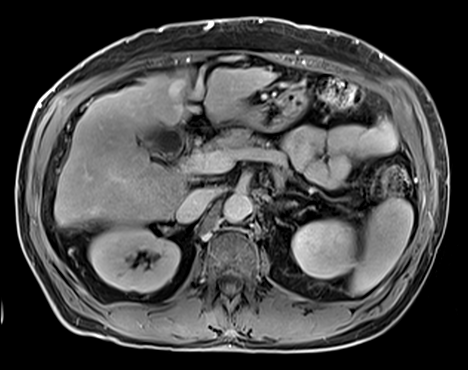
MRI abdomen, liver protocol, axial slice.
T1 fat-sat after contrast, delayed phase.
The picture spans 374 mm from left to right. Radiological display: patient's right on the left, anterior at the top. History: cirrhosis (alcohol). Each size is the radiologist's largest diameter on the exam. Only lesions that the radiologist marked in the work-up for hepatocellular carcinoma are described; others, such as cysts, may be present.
Findings: Lesion of 10 mm in segment VI. It stays brighter than the liver in the delayed phase (no washout) and shows no capsule.
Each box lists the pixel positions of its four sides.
Position of the lesion: left=92, top=207, right=100, bottom=214.
Impression: On the whole exam it was read as LI-RADS category LR-2 (probably benign). Final label: hemangioma.